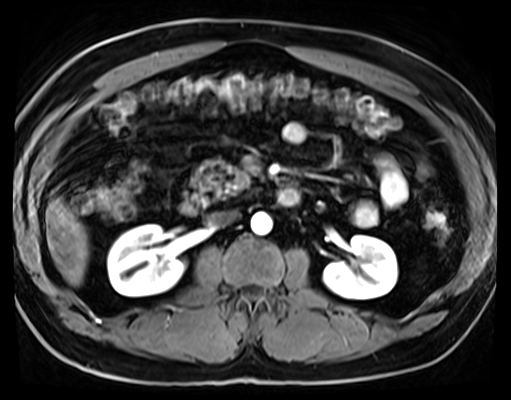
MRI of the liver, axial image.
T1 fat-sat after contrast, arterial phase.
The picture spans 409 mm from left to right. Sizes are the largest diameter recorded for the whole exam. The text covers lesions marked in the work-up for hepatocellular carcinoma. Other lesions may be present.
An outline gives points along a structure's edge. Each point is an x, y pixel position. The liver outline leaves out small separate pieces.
The outline of the liver runs through 56,200 60,200 68,207 86,234 86,265 83,277 79,283 74,282 62,269 55,257 49,237 48,212 50,205.